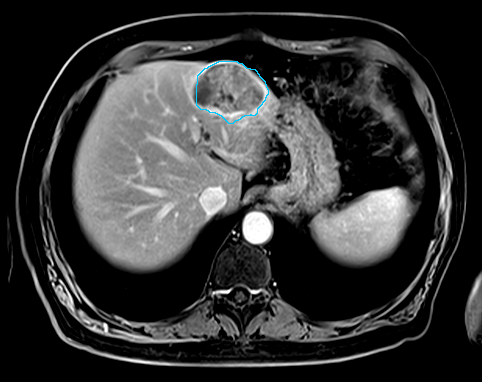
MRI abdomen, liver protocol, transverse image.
Fat-suppressed T1, delayed phase.
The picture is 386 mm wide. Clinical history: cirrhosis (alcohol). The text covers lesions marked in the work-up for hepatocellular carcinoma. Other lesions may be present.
This image shows a lesion of 62 mm in segments 2 and 3. It is darker than the liver in the delayed phase (washout) and has an enhancing capsule.
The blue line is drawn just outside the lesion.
With all sequences, the radiologist's category is LR-5 (definitely HCC). HCC by imaging criteria.